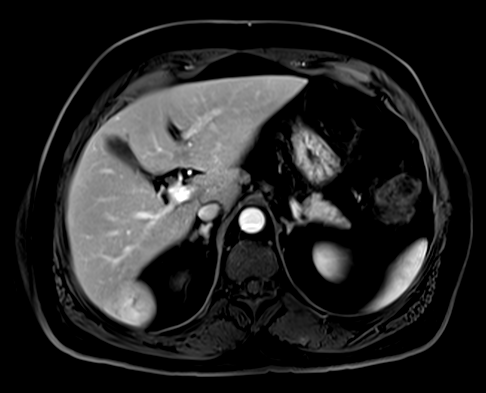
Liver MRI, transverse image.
Portal venous phase T1 with fat suppression.
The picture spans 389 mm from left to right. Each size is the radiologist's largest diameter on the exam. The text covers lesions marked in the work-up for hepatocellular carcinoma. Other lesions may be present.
There is a 5.0 cm lesion in segments VI and VII. It stays brighter than the liver in the portal venous phase (no washout). It is cut away from its widest part here. An enhancing capsule in the portal venous phase was recorded for this lesion.
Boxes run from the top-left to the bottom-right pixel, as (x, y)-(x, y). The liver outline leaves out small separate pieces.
The liver lies within (68, 80)-(301, 325).